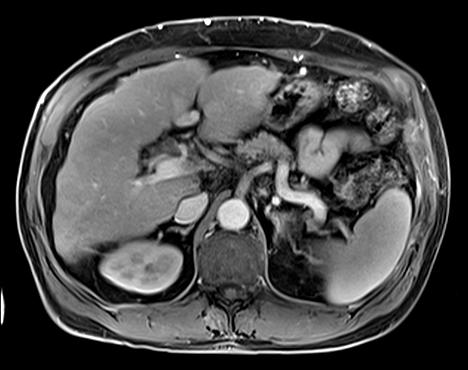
MRI abdomen, liver protocol, transverse image.
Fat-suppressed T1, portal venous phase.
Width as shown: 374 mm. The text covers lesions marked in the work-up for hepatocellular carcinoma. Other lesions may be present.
Description: 16 mm observation in segment 3. It does not wash out in the portal venous phase and has no enhancing capsule.
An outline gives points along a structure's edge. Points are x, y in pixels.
The outline of the observation runs through (209, 102) (217, 103) (220, 107) (220, 115) (215, 120) (210, 120) (204, 114) (204, 107) (206, 103).